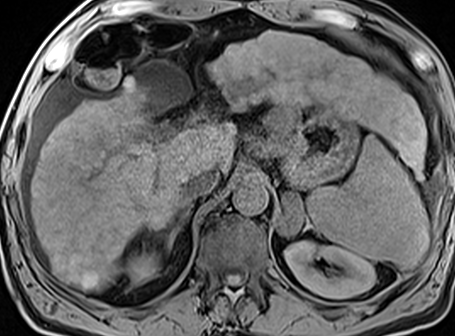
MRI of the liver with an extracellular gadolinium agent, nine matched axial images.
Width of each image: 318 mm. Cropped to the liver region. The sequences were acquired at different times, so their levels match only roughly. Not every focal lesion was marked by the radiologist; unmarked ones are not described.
(1/9) Pre-contrast T1 with fat suppression. A 16 mm segment 7 lesion is hyperintense on pre-contrast T1.
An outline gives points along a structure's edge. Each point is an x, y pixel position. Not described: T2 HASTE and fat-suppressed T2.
The outline of the lesion runs through 84,271 95,271 97,273 97,283 88,290 84,290 81,285 82,274.
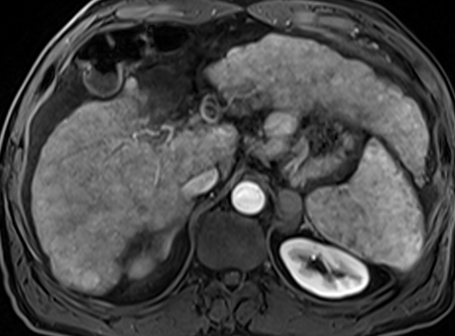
(2/9) Fat-suppressed T1, arterial phase. The lesion is hyperintense in the arterial phase. Outline of the lesion: 85,271 94,271 99,277 93,290 87,290 81,286 82,275.
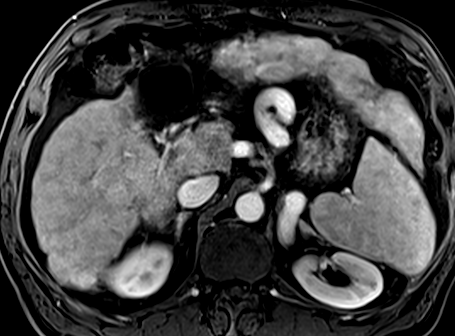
(3/9) Portal venous phase T1 with fat suppression. The lesion stays brighter than the liver in the portal venous phase (no washout) and has no enhancing capsule. The outline of the lesion runs through 82,272 90,272 96,277 96,281 88,289 82,289 77,284 77,279.
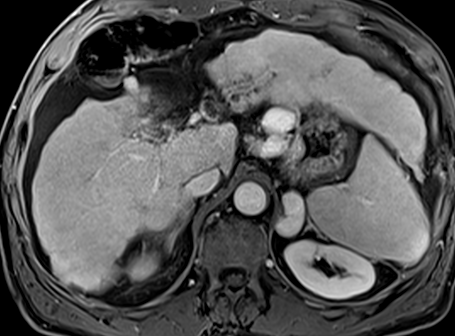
(4/9) Delayed phase T1 with fat suppression. The lesion cannot be told from the liver in the delayed phase.
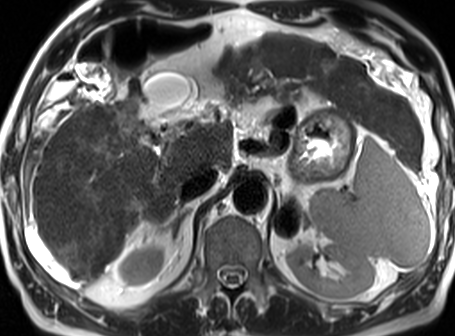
(5/9) T2 HASTE.
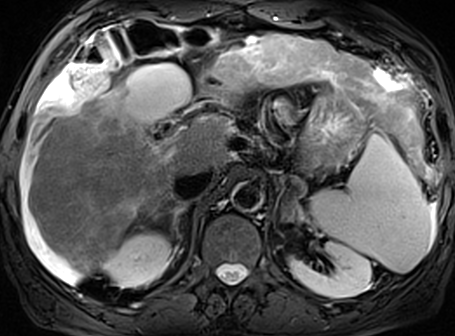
(6/9) T2 fat-sat.
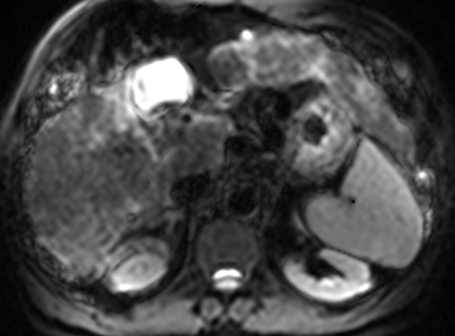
(7/9) DWI at low b-value, b50.
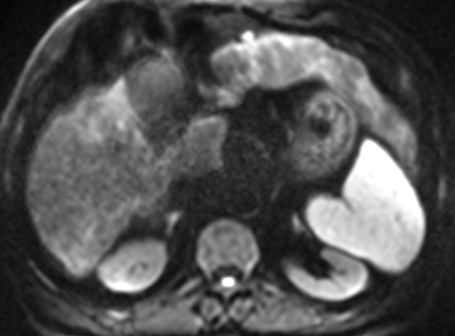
(8/9) Diffusion-weighted, high b-value (b = 800). The lesion is not visible on high b-value diffusion.
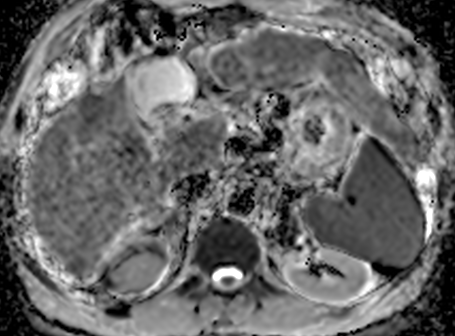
(9/9) Apparent diffusion coefficient map. The lesion cannot be told from the liver on the ADC map.
There is no restricted diffusion. Major features: arterial phase hyperenhancement. LI-RADS category LR-3 (intermediate probability of malignancy). The radiologist's working diagnosis was a dysplastic nodule.